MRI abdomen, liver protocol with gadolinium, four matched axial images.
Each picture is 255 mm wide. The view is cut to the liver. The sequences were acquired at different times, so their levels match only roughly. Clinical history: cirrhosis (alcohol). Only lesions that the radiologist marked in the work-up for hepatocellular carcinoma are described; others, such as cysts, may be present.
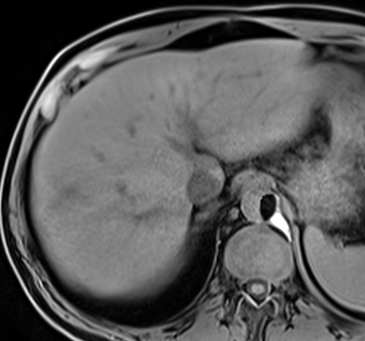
Image 1: Unenhanced T1 fat-sat.
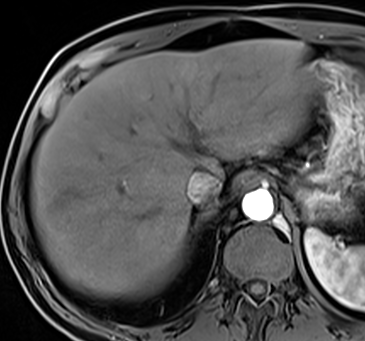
Image 2: T1 fat-sat after contrast, arterial phase.
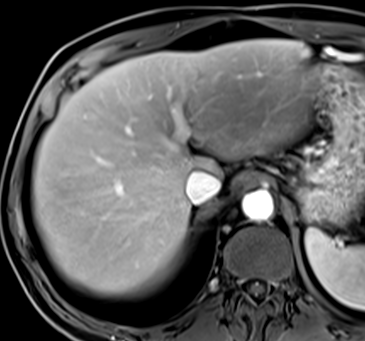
Image 3: Fat-suppressed T1, portal venous phase.
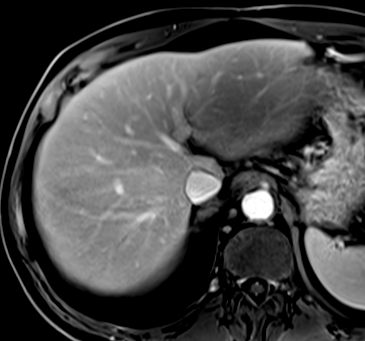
Image 4: Delayed phase T1 with fat suppression.
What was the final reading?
No HCC was found on this exam.